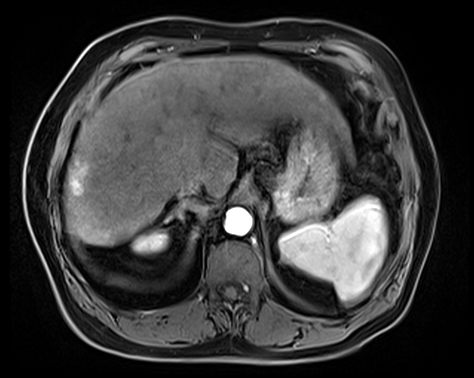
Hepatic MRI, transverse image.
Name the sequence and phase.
T1 fat-sat after contrast, arterial phase.
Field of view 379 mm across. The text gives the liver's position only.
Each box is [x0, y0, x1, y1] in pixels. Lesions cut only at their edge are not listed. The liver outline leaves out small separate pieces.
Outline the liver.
The liver lies within [68, 61, 346, 239].